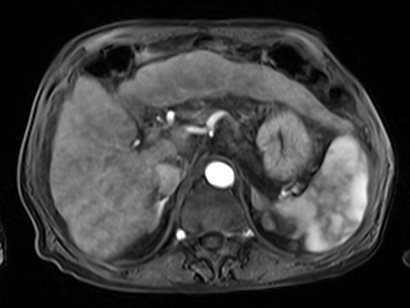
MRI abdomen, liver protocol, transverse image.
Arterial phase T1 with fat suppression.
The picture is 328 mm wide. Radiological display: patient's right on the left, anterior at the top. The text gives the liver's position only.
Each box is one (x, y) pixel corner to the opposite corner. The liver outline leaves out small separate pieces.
Bounding box of the liver: (51, 53) to (351, 256).